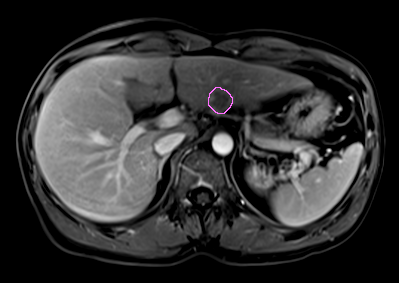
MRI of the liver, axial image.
Portal venous phase T1 with fat suppression.
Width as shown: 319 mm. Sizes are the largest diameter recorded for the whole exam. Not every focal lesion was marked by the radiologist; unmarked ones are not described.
There is an observation of 18 mm in segment 3. It is darker than the liver in the portal venous phase (washout). The radiologist also recorded an enhancing capsule in the portal venous phase.
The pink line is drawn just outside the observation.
With all sequences, the radiologist's category is LR-5 (definitely HCC). Biopsy showed moderately differentiated hepatocellular carcinoma.